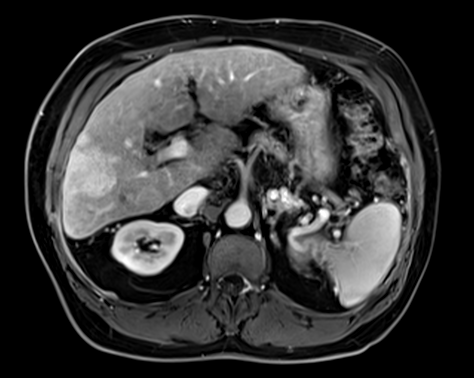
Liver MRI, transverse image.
T1 fat-sat after contrast, portal venous phase.
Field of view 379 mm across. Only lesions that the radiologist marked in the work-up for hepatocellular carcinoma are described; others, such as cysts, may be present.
Findings: A 63 mm mass in segments V, VI, VII and VIII is seen. It remains hyperintense to the liver in the portal venous phase without washout and shows no capsule.
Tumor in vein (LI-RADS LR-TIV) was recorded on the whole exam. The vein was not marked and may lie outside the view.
Summary: Tissue diagnosis: HCC.